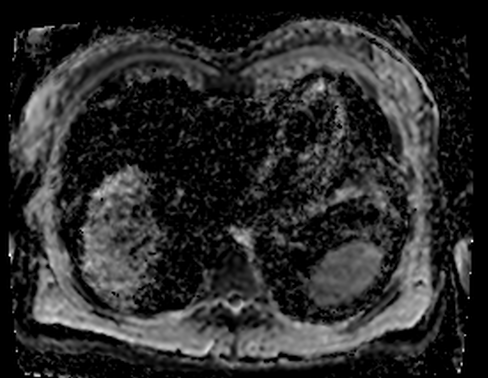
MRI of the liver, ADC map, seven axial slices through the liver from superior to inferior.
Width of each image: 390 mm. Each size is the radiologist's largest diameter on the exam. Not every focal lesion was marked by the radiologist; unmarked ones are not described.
(1/7)
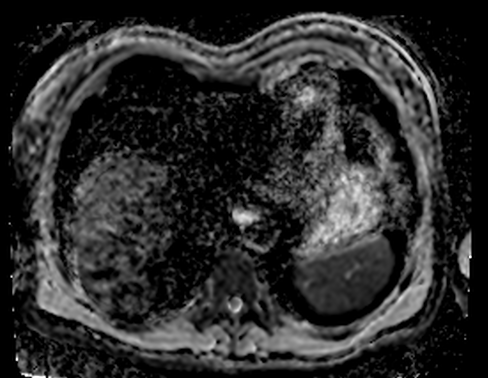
(2/7)
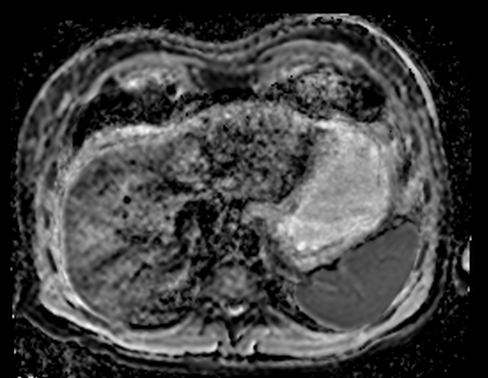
(3/7)
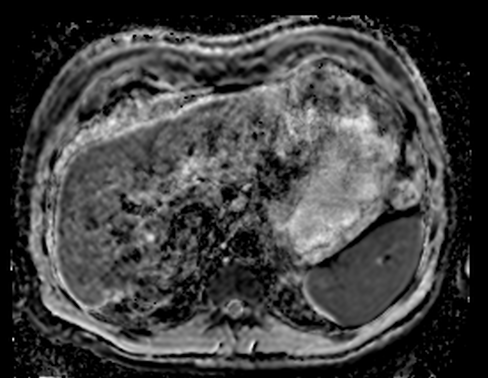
(4/7)
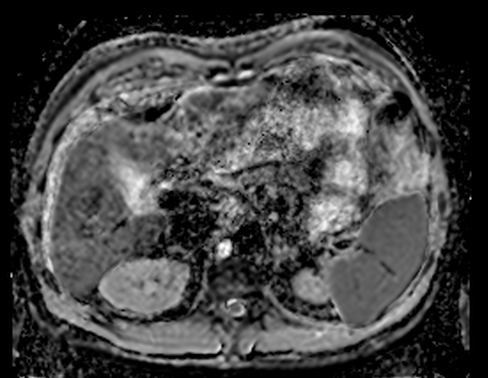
(5/7)
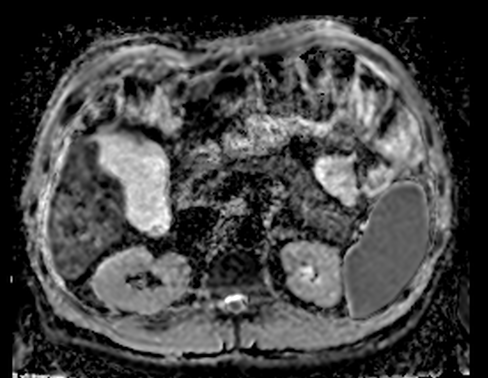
(6/7)
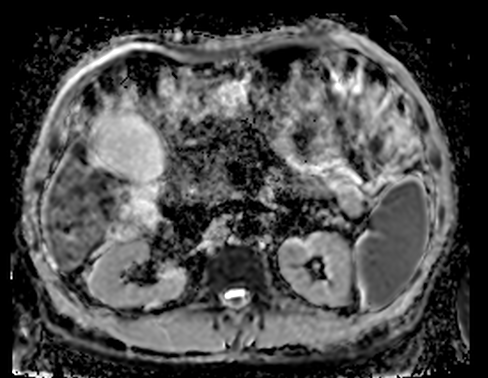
(7/7)
Conclusion: No hepatocellular carcinoma was diagnosed in this patient. Known cirrhosis.